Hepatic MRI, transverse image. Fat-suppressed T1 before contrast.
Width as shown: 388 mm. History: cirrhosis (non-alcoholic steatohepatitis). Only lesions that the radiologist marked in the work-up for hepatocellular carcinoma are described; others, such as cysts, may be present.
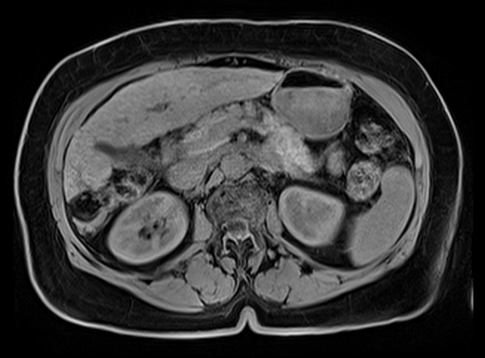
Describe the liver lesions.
3.0 cm segment V observation. It is about isointense to the liver on pre-contrast T1.
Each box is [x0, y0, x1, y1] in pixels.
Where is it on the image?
The observation lies within [81, 157, 110, 190].